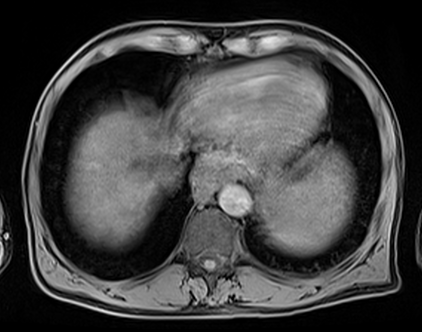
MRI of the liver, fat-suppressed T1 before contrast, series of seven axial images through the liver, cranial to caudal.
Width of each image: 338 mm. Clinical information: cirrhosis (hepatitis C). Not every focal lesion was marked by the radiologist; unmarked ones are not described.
(1/7)
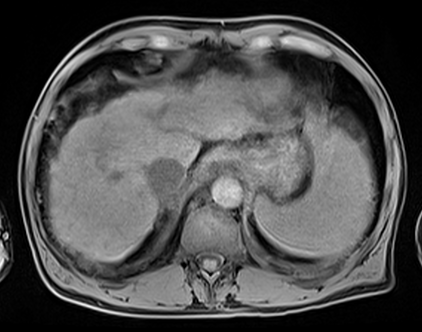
(2/7)
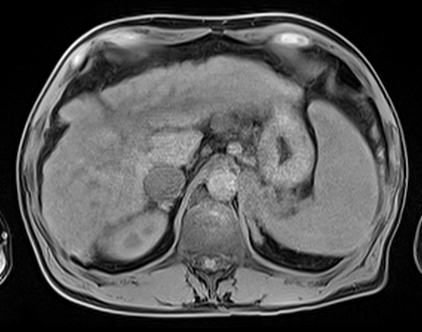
(3/7)
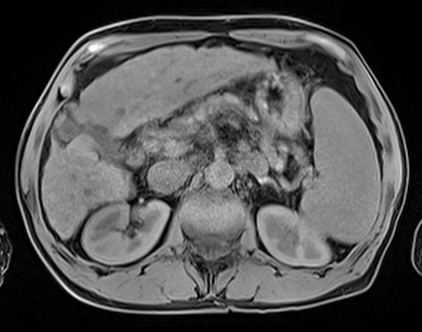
(4/7) A 29 mm segment 5 lesion is about isointense to the liver on pre-contrast T1.
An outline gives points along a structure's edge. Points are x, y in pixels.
The outline of the lesion runs through 80,135 89,135 98,150 98,156 96,158 95,165 87,168 78,168 75,166 69,159 68,155 68,145.
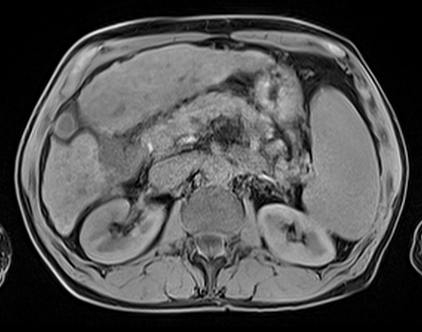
(5/7) The lesion is seen again. Outline of the lesion: 81,135 90,135 96,141 95,153 93,158 88,161 80,161 72,156 72,144.
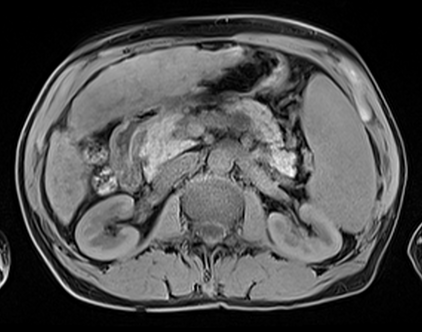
(6/7)
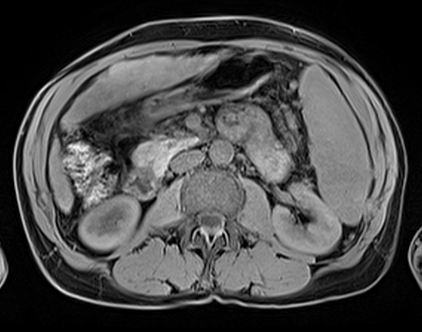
(7/7)
Summary: Marked on the whole exam (one): 29 mm segment 5 lesion, LR-5, biopsy-proven HCC. Single tumor, early stage by the Barcelona criteria. The radiologist recorded extensive cirrhotic distortion, a nodular contour and varices as a sign of portal hypertension.